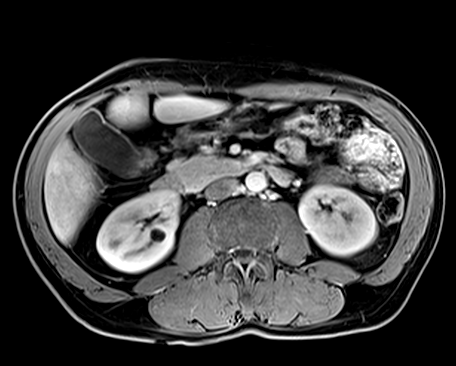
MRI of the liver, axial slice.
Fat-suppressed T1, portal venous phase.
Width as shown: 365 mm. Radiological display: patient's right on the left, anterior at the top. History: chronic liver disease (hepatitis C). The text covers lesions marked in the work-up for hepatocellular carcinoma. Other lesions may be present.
Summary: This patient had no HCC.
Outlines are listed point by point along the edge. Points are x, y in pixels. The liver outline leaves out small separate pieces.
The outline of the liver runs through 66,141 70,144 70,147 73,150 73,155 82,162 92,174 92,199 77,226 74,227 73,233 65,242 63,242 57,236 48,212 47,171 48,164 54,152. A separate part of the liver in this plane: 169,98 202,98 209,101 225,102 227,107 193,119 166,120 159,116 154,110 154,105 155,101. A separate part of the liver in this plane: 120,96 145,96 144,122 135,128 124,128 109,118 109,104 113,99.